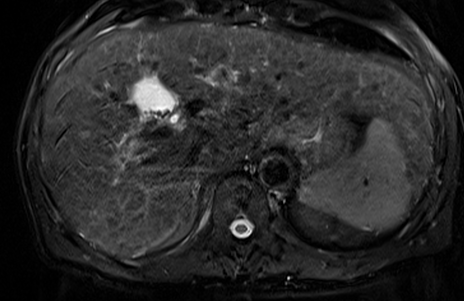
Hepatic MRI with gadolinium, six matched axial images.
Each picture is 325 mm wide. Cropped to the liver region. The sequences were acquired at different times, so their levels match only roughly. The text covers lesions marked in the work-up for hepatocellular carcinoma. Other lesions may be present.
(1/6) T2 with fat suppression.
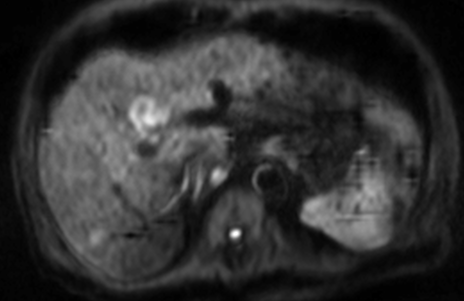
(2/6) Diffusion-weighted, high b-value (b = 600 s/mm²). A nodule of 17 mm in segment 1 is brighter than the liver on high b-value diffusion.
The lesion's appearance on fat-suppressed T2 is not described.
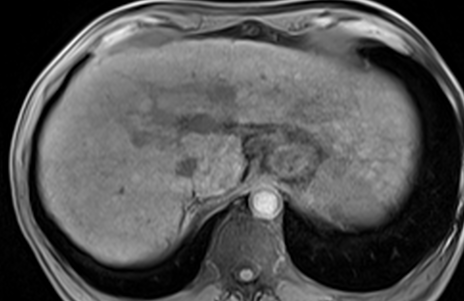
(3/6) Pre-contrast T1 with fat suppression. The nodule in segment 1 is about isointense to the liver on pre-contrast T1.
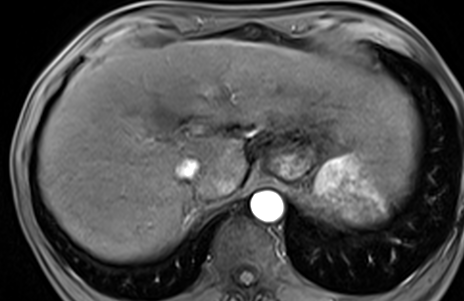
(4/6) Fat-suppressed T1, arterial phase. The nodule in segment 1 is hyperenhancing in the arterial phase.
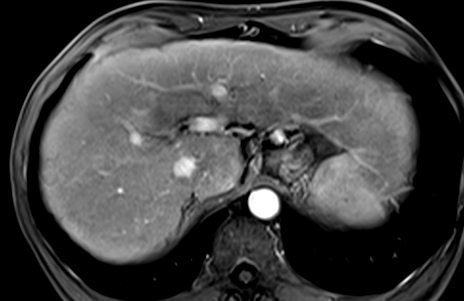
(5/6) Fat-suppressed T1, portal venous phase. The nodule in segment 1 stays brighter than the liver in the portal venous phase (no washout).
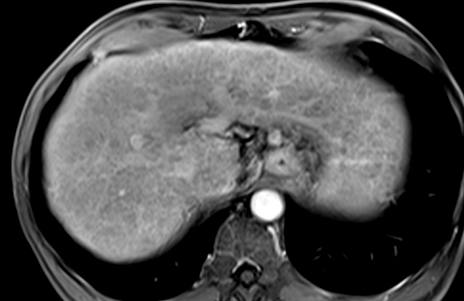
(6/6) Fat-suppressed T1, delayed phase. The nodule in segment 1 is brighter than the liver in the delayed phase.
Findings: An enhancing capsule in the delayed phase was recorded for this lesion. Washout in the delayed phase was recorded for this lesion but is not obvious on these images.
IMPRESSION: 17 mm nodule in segment 1. Major LI-RADS features recorded: arterial phase hyperenhancement, washout and an enhancing capsule. LI-RADS category LR-5 (definitely HCC). HCC by imaging criteria. Also in view: a 15 mm nodule in segment 7 (LR-5, HCC by imaging).